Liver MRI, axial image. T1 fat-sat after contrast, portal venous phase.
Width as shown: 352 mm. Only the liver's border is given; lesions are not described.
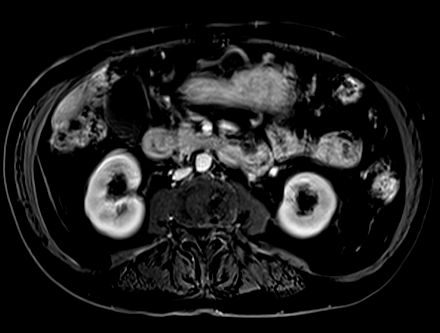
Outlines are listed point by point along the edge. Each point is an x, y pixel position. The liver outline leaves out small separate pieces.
Liver outline: 75,95 77,95 76,109 67,117 57,119 56,117 62,106.